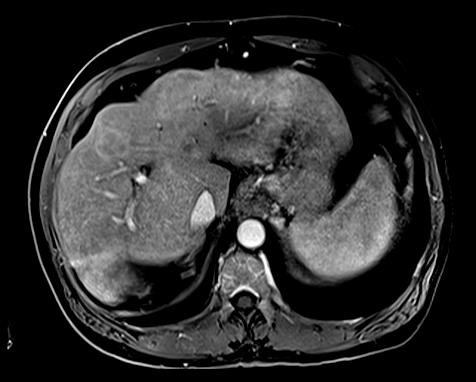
MRI of the liver, axial image.
T1 fat-sat after contrast, portal venous phase.
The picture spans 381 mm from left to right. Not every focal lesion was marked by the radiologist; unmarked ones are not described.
FINDINGS: This image shows a 2.8 cm nodule in segment VIII. It does not wash out in the portal venous phase and has an enhancing capsule.
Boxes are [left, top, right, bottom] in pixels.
The nodule lies within [96, 132, 126, 156]. A second reader placed it within [96, 130, 126, 157].